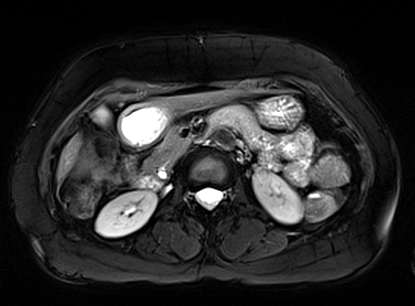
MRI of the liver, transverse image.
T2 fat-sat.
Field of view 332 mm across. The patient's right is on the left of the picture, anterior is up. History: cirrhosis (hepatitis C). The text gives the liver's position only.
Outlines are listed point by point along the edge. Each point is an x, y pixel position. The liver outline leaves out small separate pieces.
The outline of the liver runs through (224, 89) (294, 89) (297, 91) (292, 90) (274, 91) (272, 93) (241, 94) (219, 105) (181, 114) (175, 119) (172, 119) (169, 113) (160, 105) (149, 99) (153, 97) (178, 97) (180, 95) (202, 94) (204, 92) (222, 91). A separate part of the liver in this plane: (80, 131) (81, 143) (76, 152) (75, 159) (63, 176) (58, 179) (57, 167) (61, 154) (74, 135).